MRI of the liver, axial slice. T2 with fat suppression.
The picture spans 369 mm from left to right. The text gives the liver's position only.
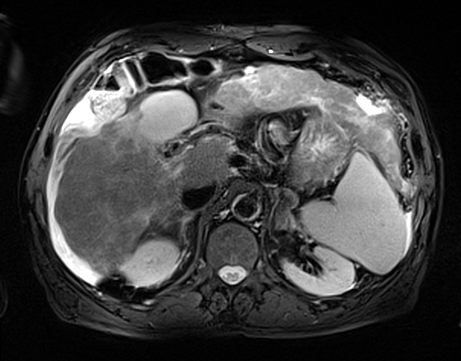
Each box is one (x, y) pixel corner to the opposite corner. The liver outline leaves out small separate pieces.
Bounding box of the liver: (57, 112) to (230, 270). A separate part of the liver in this plane: (218, 68) to (410, 196).